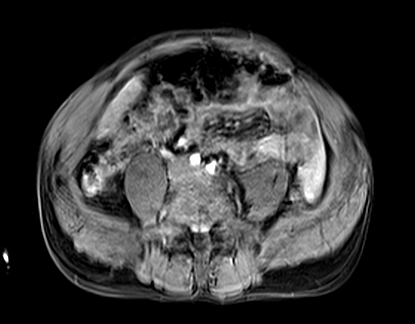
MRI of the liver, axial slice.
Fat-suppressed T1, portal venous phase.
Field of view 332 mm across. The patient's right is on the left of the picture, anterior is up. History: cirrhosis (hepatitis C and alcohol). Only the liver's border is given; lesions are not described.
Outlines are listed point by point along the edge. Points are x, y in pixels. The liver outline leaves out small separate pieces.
The liver's border passes through 133,80 140,80 137,91 126,100 125,105 117,115 113,124 106,128 104,121 107,111.